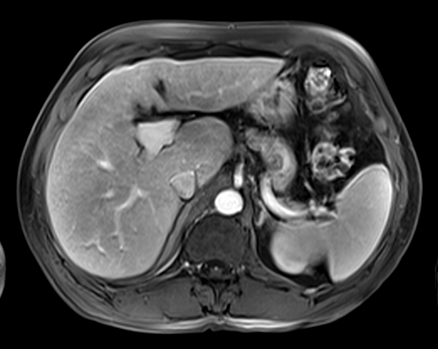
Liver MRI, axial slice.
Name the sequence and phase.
T1 fat-sat after contrast, portal venous phase.
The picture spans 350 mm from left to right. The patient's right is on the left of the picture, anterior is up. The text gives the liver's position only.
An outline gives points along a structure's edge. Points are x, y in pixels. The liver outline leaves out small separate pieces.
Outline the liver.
Liver outline: (150, 60) (169, 60) (181, 65) (195, 62) (281, 64) (242, 98) (219, 108) (177, 105) (161, 108) (154, 101) (146, 105) (140, 98) (133, 101) (128, 118) (130, 138) (135, 155) (143, 163) (155, 161) (175, 148) (184, 137) (185, 127) (198, 119) (212, 119) (223, 124) (229, 133) (229, 145) (217, 167) (202, 183) (198, 182) (200, 174) (193, 165) (167, 176) (167, 187) (177, 198) (177, 203) (165, 234) (152, 257) (145, 266) (131, 273) (108, 273) (84, 266) (67, 247) (52, 209) (52, 175) (62, 143) (81, 105) (92, 91) (114, 72) (136, 69).